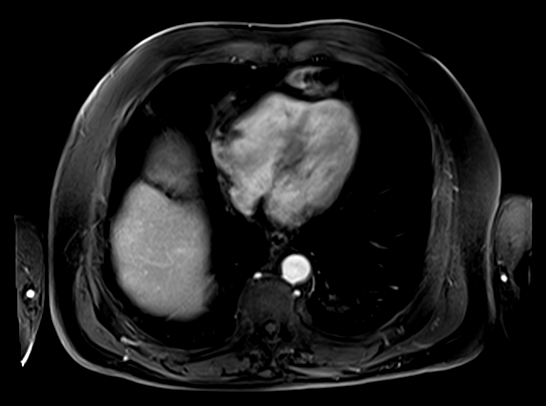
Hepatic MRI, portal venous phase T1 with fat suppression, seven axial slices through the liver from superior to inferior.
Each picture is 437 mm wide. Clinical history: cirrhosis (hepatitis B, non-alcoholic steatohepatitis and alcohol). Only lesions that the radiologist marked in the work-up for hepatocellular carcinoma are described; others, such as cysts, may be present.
Image 1 of 7
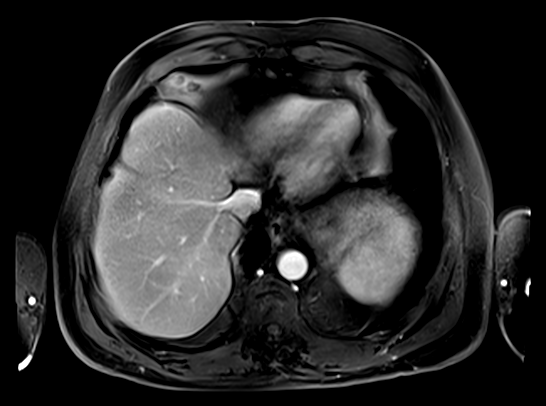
Image 2 of 7
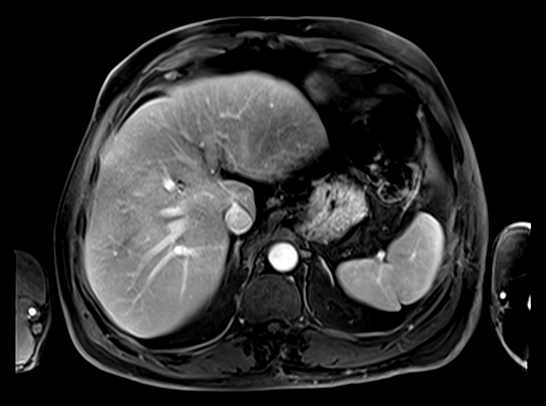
Image 3 of 7
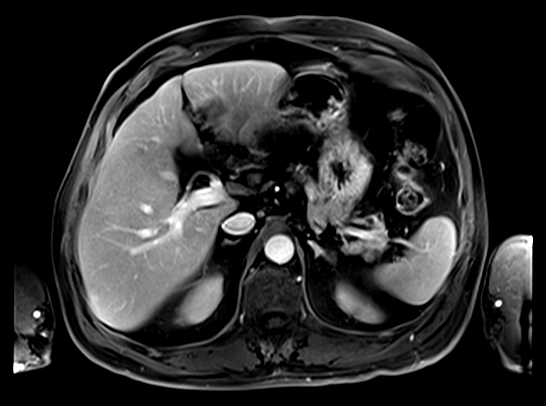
Image 4 of 7
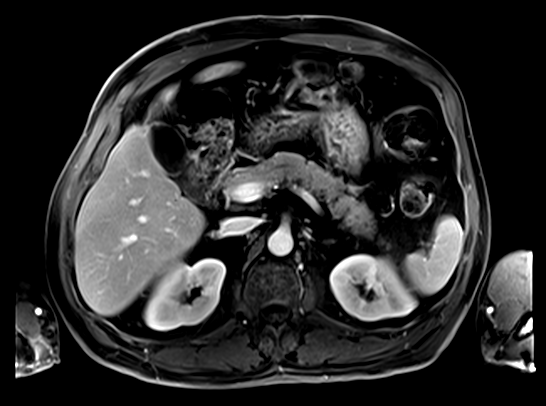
Image 5 of 7
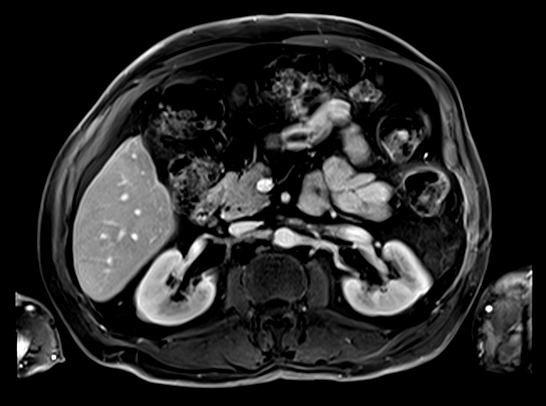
Image 6 of 7
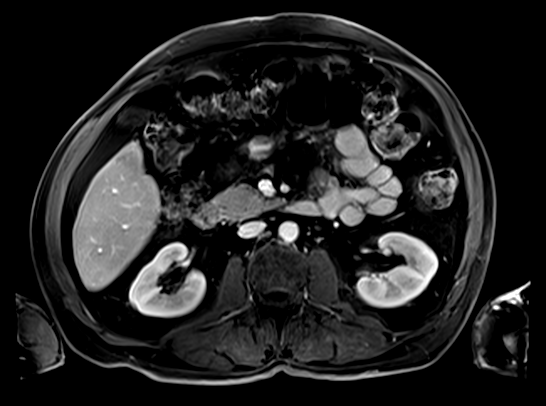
Image 7 of 7
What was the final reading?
No HCC was found on this exam.